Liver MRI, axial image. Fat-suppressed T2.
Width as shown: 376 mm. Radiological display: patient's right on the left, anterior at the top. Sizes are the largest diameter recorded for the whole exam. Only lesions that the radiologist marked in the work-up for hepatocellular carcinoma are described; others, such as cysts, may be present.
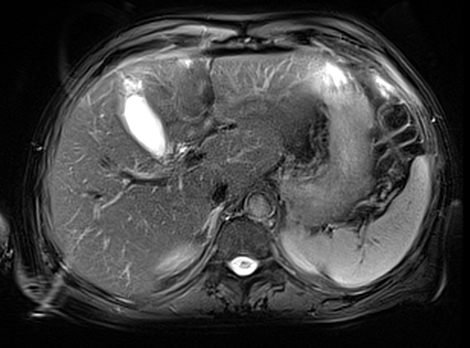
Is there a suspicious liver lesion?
No hepatocellular carcinoma was diagnosed in this patient. The liver is cirrhotic.